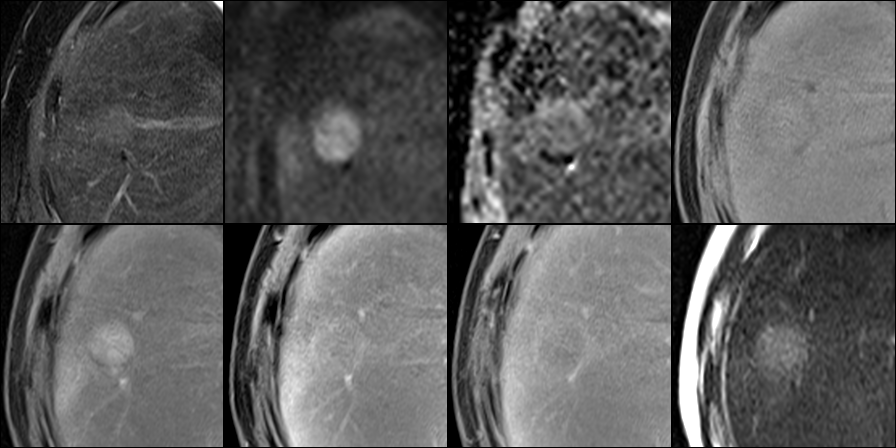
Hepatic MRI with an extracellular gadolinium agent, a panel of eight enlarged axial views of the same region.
Top row, left to right: fat-suppressed T2; high-b DWI; ADC map; pre-contrast T1. Bottom row: arterial phase; portal venous phase; delayed phase; T2 HASTE.
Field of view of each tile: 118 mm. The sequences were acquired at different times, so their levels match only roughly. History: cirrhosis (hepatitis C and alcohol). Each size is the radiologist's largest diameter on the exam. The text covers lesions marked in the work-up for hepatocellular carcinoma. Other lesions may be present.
A 3.7 cm observation in segment 8 is seen. It is mildly hyperintense on T2. It has a higher ADC than the liver. It has nearly the same signal as the liver on pre-contrast T1. It is hyperenhancing in the arterial phase. It is about isointense to the liver in the portal venous phase. It is partly darker than the liver in the delayed phase (subtle washout) and is bordered by an enhancing capsule.
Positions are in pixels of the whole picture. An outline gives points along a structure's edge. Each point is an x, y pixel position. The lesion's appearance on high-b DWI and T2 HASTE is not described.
On the delayed phase tile, the outline of the observation runs through 550,323 576,325 584,336 584,351 581,362 568,378 547,377 537,365 540,331. LR-5, definitely HCC. Biopsy showed moderately differentiated hepatocellular carcinoma.